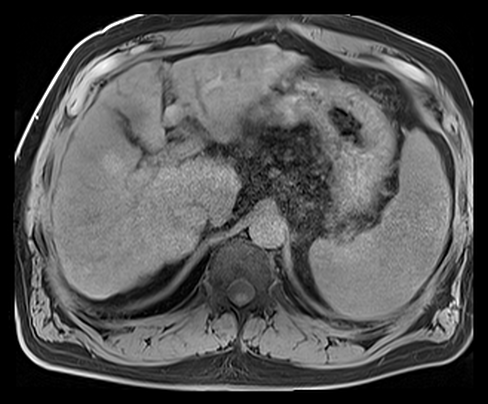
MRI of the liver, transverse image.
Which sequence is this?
Pre-contrast T1 with fat suppression.
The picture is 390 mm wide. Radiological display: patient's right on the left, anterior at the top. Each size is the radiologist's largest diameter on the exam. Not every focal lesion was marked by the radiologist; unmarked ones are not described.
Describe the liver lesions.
A 1.8 cm segment 5 lesion is seen. It has high signal on pre-contrast T1.
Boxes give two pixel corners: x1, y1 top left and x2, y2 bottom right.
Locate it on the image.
Bounding box of the lesion: x1=102 y1=154 x2=121 y2=172.